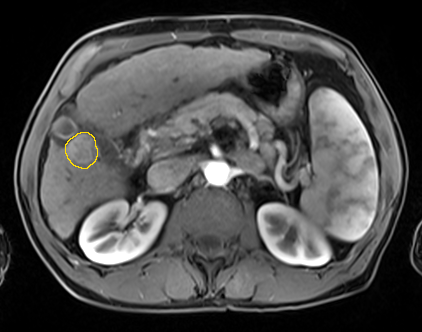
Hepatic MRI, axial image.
Arterial phase T1 with fat suppression.
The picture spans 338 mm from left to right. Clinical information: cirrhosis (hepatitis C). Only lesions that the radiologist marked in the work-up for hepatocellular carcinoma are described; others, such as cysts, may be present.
Description: A 29 mm segment V nodule is seen. It shows arterial phase hyperenhancement.
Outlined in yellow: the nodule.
Impression: On the whole exam it was read as LI-RADS category LR-5 (definitely HCC). Biopsy showed well differentiated hepatocellular carcinoma.